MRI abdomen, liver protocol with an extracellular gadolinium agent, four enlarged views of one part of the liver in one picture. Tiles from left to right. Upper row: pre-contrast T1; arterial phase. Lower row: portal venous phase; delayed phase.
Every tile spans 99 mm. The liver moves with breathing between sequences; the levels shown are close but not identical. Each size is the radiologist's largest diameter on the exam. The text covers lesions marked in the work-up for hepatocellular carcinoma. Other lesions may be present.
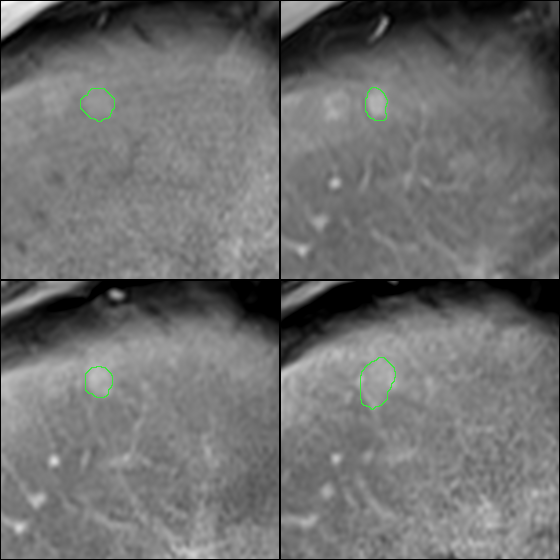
FINDINGS: There is a segment 2 nodule. It is visible on pre-contrast T1. It shows arterial phase hyperenhancement. It remains hyperintense to the liver in the portal venous phase without washout and has no enhancing capsule. It stays brighter than the liver in the delayed phase (no washout). These views pass off its widest part.
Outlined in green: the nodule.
Summary: Nodule in segment 2. Major features: arterial phase hyperenhancement. LR-4, probably HCC. The major features alone give LR-3; ancillary features allow a step up to LR-4. Recorded as a presumed dysplastic nodule; not diagnosed as HCC.